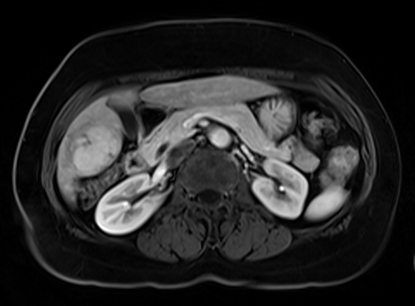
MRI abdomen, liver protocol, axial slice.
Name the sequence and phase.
T1 fat-sat after contrast, arterial phase.
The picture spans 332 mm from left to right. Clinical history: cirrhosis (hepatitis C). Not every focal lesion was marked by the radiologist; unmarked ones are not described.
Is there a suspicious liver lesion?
A 47 mm lesion in segment V is seen. It is hyperenhancing in the arterial phase.
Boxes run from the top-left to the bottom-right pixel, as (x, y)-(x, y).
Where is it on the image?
Bounding box of the lesion: (72, 126)-(119, 175).